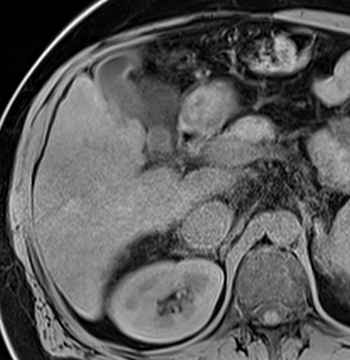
MRI of the liver with an extracellular gadolinium agent, three axial images at one level of the liver.
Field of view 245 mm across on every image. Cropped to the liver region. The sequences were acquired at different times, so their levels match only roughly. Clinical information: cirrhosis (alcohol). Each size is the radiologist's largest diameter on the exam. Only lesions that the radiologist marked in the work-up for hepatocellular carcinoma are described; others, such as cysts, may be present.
1. Pre-contrast T1 with fat suppression.
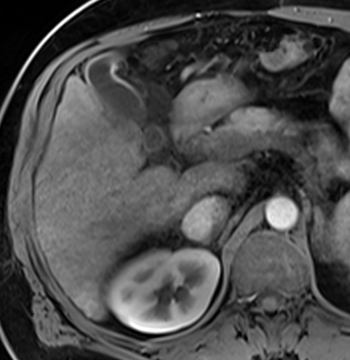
2. Arterial phase T1 with fat suppression.
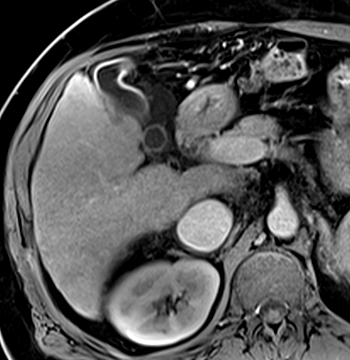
3. T1 fat-sat after contrast, portal venous phase.
Conclusion: This patient had no HCC.